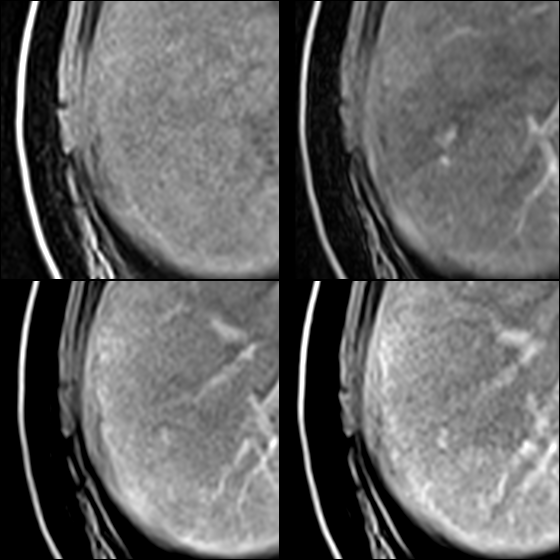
MRI abdomen, liver protocol with extracellular contrast, four enlarged views of one part of the liver in one picture.
Tiles from left to right. Upper row: pre-contrast T1; arterial phase. Lower row: portal venous phase; delayed phase.
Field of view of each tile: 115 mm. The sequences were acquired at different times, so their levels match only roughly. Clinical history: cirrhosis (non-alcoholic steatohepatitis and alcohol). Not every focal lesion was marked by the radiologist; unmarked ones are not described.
Reading: This image shows an observation of 1.2 cm in segment 7. It enhances more than the liver in the arterial phase. It has no correlate on pre-contrast T1, in the portal venous phase or in the delayed phase. Seen only after contrast and without washout or capsule, it fits nodule-like arterial phase hyperenhancement (NAPH).
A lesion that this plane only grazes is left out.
Conclusion: Observation of 1.2 cm in segment 7. Major features: arterial phase hyperenhancement. LR-3 (intermediate probability of malignancy). Recorded as a presumed dysplastic nodule; not diagnosed as HCC.